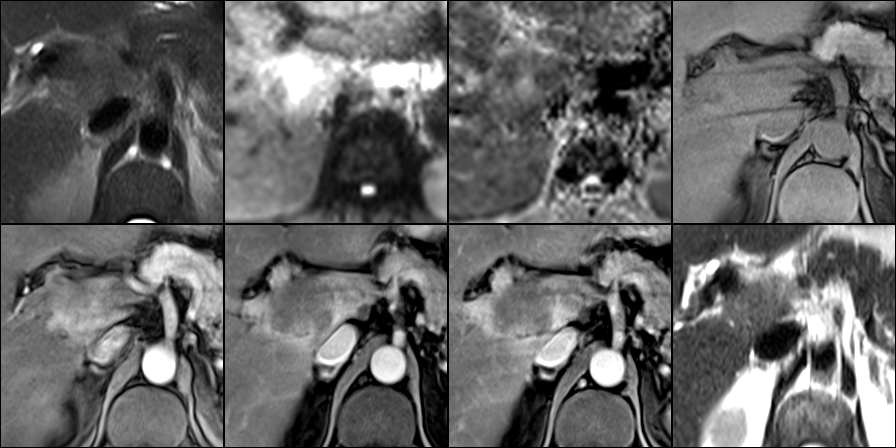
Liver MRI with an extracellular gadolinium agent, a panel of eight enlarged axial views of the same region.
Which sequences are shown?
Tiles from left to right. Upper row: fat-suppressed T2; high-b DWI; ADC map; pre-contrast T1. Lower row: arterial phase; portal venous phase; delayed phase; T2 HASTE.
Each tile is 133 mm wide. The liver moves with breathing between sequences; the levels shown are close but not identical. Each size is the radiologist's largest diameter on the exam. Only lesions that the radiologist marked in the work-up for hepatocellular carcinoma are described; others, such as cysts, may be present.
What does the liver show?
There is a 70 mm segment I lesion. It is slightly brighter than the liver on T2. It is visible on the ADC map. It has low signal on pre-contrast T1. It enhances more than the liver in the arterial phase. It shows subtle washout in the portal venous phase and is bordered by an enhancing capsule. It is darker than the liver in the delayed phase (washout).
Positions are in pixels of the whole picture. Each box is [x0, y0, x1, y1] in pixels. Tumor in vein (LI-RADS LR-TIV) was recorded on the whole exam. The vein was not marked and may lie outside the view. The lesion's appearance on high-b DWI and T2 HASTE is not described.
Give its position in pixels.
Position of the lesion on the pre-contrast T1 tile: [695, 57, 794, 100].
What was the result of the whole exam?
Lesion of 70 mm in segment I. Also recorded: mosaic architecture. Recorded as hepatocellular carcinoma.